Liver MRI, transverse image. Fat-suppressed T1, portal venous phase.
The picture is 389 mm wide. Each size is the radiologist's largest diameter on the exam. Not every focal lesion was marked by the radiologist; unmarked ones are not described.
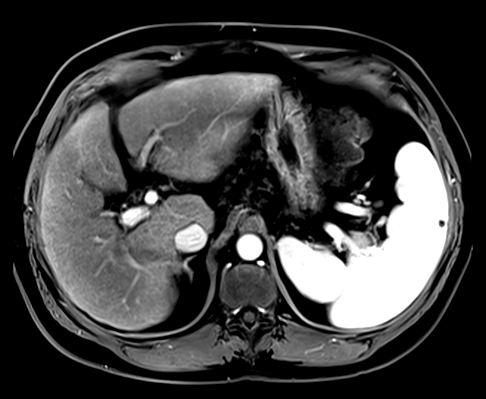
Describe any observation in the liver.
A 29 mm segment 7 lesion is seen. It shows washout in the portal venous phase and is bordered by an enhancing capsule. It is cut away from its widest part here.
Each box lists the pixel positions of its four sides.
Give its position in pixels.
The lesion lies within left=112, top=246, right=125, bottom=265.